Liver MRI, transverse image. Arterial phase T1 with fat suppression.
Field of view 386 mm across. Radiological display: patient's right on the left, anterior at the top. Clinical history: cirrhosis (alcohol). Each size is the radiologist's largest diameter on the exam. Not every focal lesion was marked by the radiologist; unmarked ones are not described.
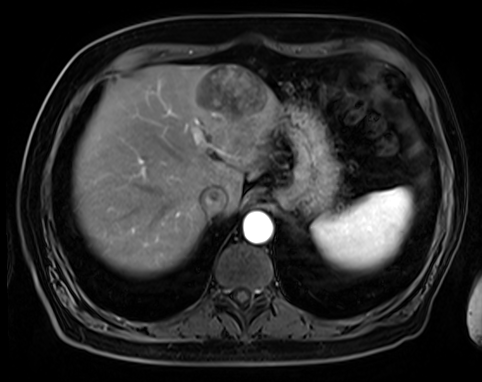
Reading: This image shows a lesion of 62 mm in segments II and III. It is darker than the liver in the arterial phase. The radiologist also recorded arterial phase hyperenhancement, which is hard to see on this image.
Conclusion: With all sequences, the radiologist's category is LI-RADS LR-5. Diagnosed as hepatocellular carcinoma on imaging.